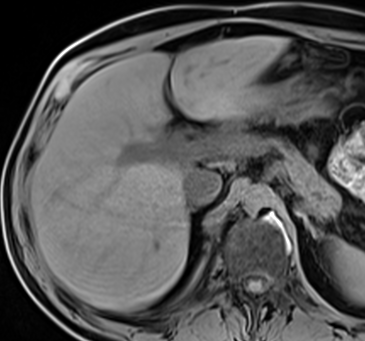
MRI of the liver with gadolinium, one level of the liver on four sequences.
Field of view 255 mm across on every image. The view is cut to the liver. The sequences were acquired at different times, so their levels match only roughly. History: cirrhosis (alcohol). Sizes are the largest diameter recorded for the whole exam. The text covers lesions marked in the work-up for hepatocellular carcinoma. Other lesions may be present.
Image 1 of 4: Unenhanced T1 fat-sat.
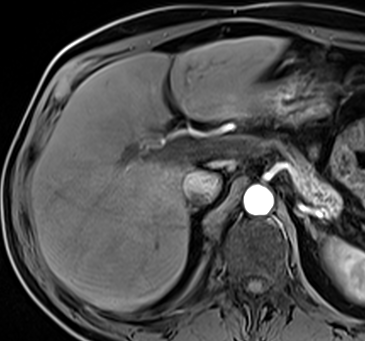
Image 2 of 4: T1 fat-sat after contrast, arterial phase.
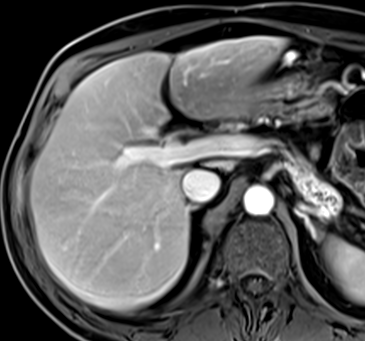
Image 3 of 4: Fat-suppressed T1, portal venous phase.
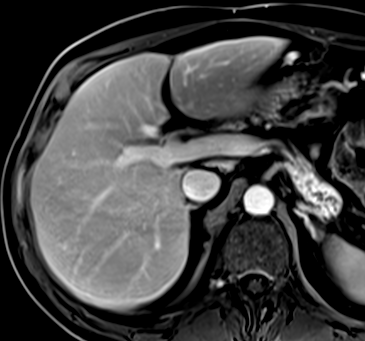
Image 4 of 4: Delayed phase T1 with fat suppression.
No hepatocellular carcinoma was diagnosed in this patient.